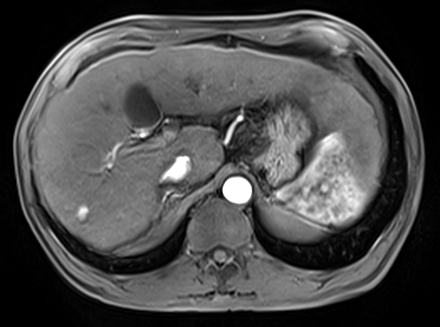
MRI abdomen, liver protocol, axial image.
Fat-suppressed T1, arterial phase.
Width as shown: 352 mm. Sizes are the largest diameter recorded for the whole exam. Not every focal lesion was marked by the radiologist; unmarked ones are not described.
Description: There is a 1.5 cm segment 7 nodule. It shows arterial phase hyperenhancement.
Conclusion: Reading of the full exam: LI-RADS LR-5. HCC by imaging criteria.